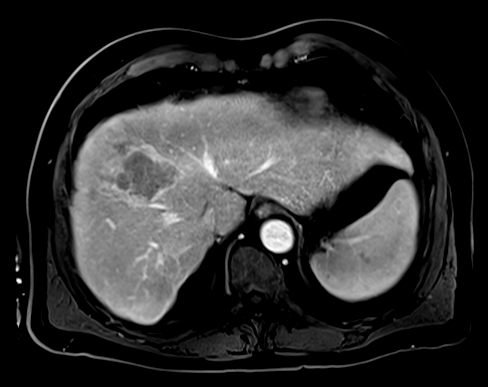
MRI abdomen, liver protocol, axial image.
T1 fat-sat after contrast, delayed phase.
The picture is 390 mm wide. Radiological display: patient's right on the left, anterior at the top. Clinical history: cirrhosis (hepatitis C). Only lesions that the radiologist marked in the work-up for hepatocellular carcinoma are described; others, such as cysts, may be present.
- Findings: A mass of 70 mm in segment 8 is seen. It washes out in the delayed phase and is bordered by an enhancing capsule.
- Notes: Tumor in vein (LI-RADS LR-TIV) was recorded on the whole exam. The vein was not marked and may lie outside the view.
- Impression: Recorded diagnosis: HCC.